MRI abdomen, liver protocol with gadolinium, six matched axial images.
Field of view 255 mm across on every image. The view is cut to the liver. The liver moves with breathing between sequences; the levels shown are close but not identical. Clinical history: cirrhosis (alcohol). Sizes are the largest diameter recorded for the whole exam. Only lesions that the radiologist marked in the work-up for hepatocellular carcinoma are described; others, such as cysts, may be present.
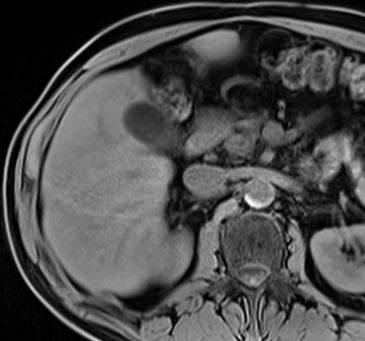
1. Unenhanced T1 fat-sat.
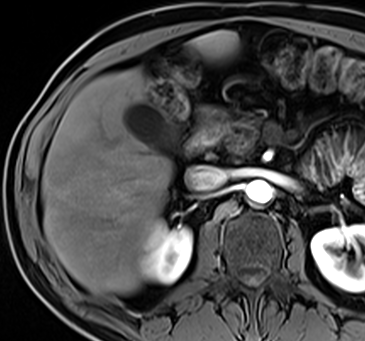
2. Fat-suppressed T1, arterial phase.
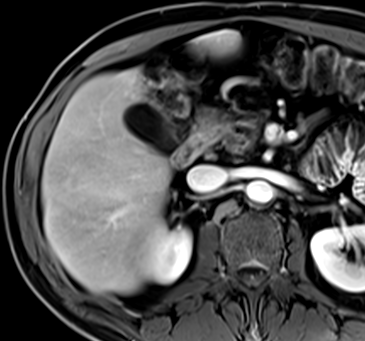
3. T1 fat-sat after contrast, portal venous phase.
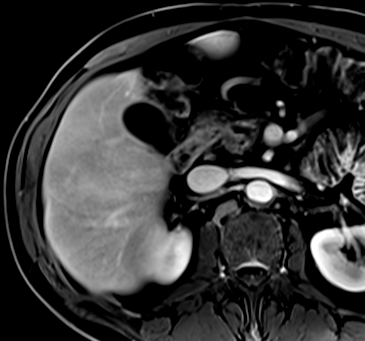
4. Delayed phase T1 with fat suppression.
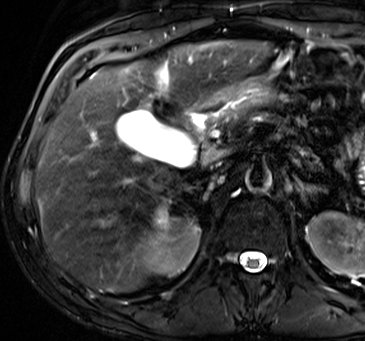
5. Fat-suppressed T2.
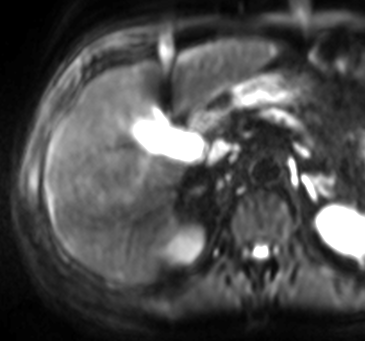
6. Diffusion-weighted, high b-value (b = 600 s/mm²).
IMPRESSION: No hepatocellular carcinoma was diagnosed in this patient.